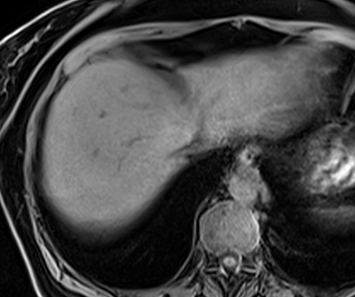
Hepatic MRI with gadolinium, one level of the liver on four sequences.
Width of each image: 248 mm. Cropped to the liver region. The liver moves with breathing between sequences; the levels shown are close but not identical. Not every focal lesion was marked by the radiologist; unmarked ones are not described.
Image 1 of 4: Fat-suppressed T1 before contrast.
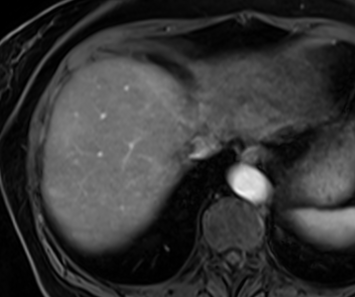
Image 2 of 4: Fat-suppressed T1, arterial phase.
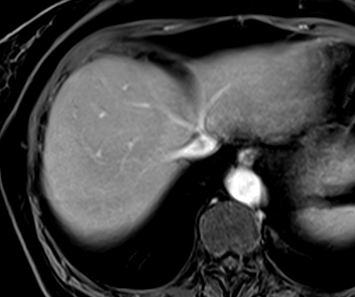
Image 3 of 4: Portal venous phase T1 with fat suppression.
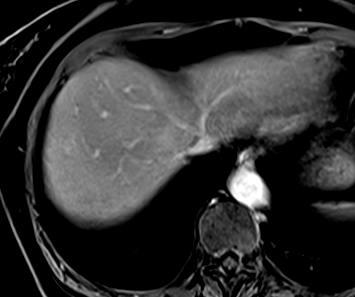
Image 4 of 4: Fat-suppressed T1, delayed phase.
Summary: No hepatocellular carcinoma was diagnosed in this patient. Background: cirrhosis.